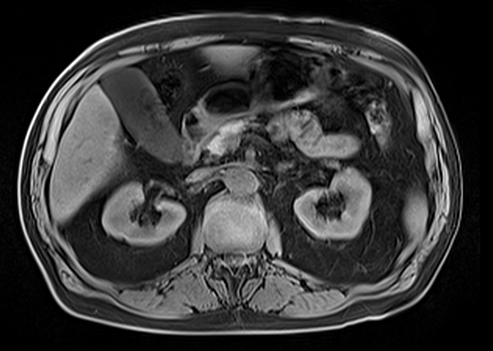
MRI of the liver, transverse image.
Pre-contrast T1 with fat suppression.
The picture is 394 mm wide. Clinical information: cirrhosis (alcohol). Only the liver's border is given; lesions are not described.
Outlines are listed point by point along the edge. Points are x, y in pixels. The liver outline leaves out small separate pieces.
The outline of the liver runs through (93, 83) (96, 85) (99, 83) (99, 88) (112, 102) (112, 106) (117, 111) (120, 135) (129, 149) (129, 168) (109, 187) (102, 189) (88, 203) (84, 204) (74, 215) (74, 218) (63, 223) (57, 220) (52, 213) (52, 179) (54, 176) (57, 141) (61, 132) (68, 125) (74, 115) (80, 98).